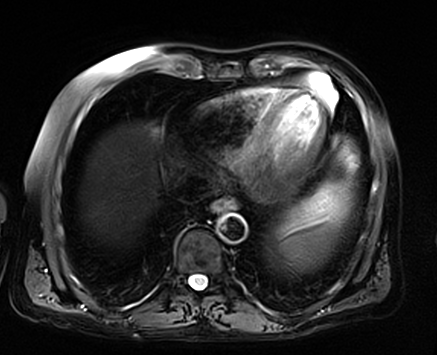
Hepatic MRI, axial slice.
T2 fat-sat.
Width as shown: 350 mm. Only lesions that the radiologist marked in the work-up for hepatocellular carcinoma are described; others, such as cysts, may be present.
Impression: This patient had no HCC. No cirrhosis was recorded.
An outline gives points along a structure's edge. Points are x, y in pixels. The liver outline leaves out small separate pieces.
The outline of the liver runs through 132,129 147,130 158,150 158,201 156,203 155,210 129,240 118,240 107,236 86,218 84,214 84,178 101,146 117,133.